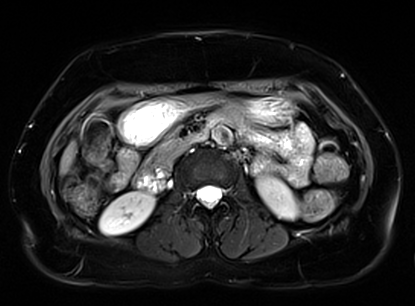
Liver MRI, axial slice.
T2 fat-sat.
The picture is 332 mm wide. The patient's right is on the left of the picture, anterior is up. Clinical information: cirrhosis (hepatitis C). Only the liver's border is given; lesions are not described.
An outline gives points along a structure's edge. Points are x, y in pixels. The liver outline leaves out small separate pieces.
Liver outline: 218,92 222,92 223,94 221,99 218,102 204,106 188,106 184,100 170,98 198,94 216,94. Another part of it: 73,143 73,152 70,160 66,168 61,170 62,156 70,144.